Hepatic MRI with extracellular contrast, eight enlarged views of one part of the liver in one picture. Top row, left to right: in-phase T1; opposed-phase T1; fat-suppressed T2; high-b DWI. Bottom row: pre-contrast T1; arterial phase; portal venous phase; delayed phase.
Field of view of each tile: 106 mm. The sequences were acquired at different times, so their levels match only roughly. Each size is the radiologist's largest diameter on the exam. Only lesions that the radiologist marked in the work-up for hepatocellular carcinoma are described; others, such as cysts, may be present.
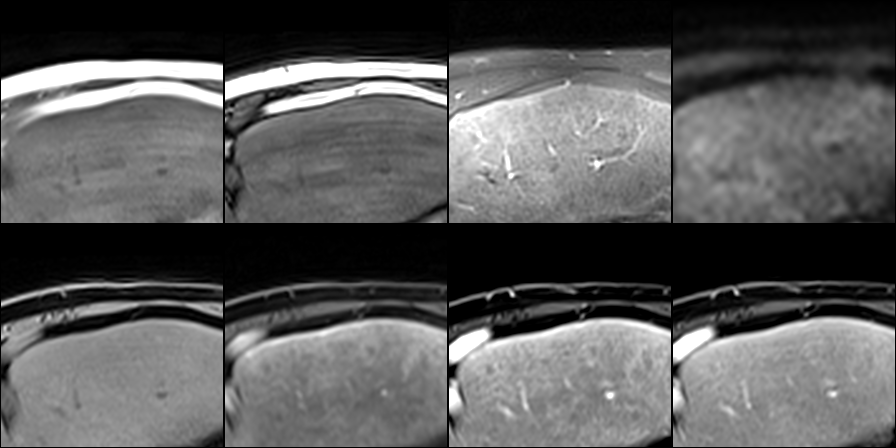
Impression: This patient had no HCC. The liver is cirrhotic.